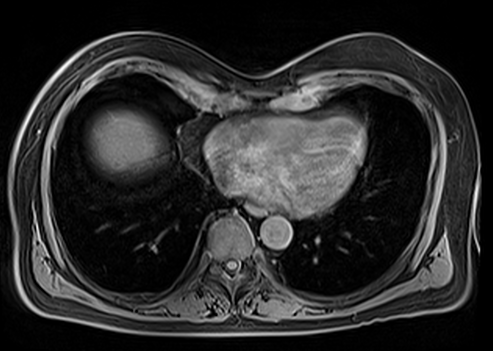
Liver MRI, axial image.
Unenhanced T1 fat-sat.
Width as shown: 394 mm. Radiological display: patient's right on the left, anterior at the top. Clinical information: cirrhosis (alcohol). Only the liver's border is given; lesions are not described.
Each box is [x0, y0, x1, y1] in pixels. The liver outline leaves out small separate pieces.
Bounding box of the liver: [97, 116, 163, 173].